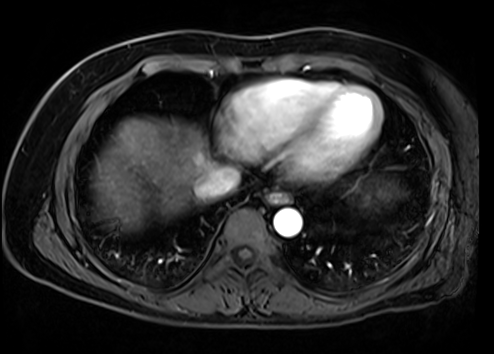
MRI of the liver, axial slice.
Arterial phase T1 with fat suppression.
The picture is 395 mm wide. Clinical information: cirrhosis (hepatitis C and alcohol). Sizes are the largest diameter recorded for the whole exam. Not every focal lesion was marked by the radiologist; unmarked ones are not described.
This image shows a lesion of 12 mm in segment IV. It enhances more than the liver in the arterial phase.
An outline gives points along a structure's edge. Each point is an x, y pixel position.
The outline of the lesion runs through 195,153 201,153 204,156 204,160 200,165 197,165 194,161. With all sequences, the radiologist's category is LR-4 (probably HCC). Recorded as a presumed dysplastic nodule; not diagnosed as HCC.